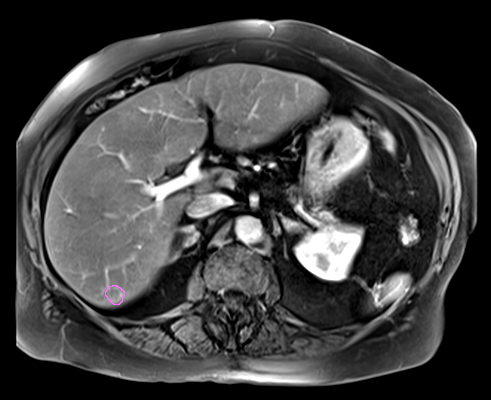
MRI of the liver, axial image.
Portal venous phase T1 with fat suppression.
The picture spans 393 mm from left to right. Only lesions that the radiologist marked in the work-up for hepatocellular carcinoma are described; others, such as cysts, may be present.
- Findings: Observation of 16 mm in segment 7. It has nearly the same signal as the liver in the portal venous phase and has an enhancing capsule. Washout in the portal venous phase was recorded for this lesion and is subtle at most on this image.
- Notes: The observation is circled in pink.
- Impression: Reading of the full exam: LR-5 (definitely HCC). HCC by imaging criteria.